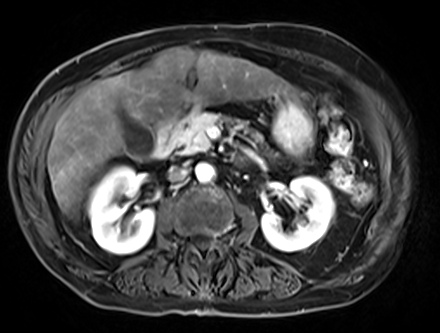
MRI abdomen, liver protocol, axial image.
T1 fat-sat after contrast, arterial phase.
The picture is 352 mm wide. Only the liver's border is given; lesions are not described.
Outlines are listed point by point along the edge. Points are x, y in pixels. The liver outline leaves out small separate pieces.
The outline of the liver runs through 173,52 209,52 222,58 241,60 280,79 287,85 287,88 264,90 239,100 198,101 188,105 182,110 173,112 160,120 149,120 144,118 139,113 131,110 127,103 120,98 117,103 117,122 122,135 122,147 116,153 110,156 105,156 94,166 75,192 70,207 65,210 55,193 52,181 54,139 55,131 59,124 67,113 82,98 100,85 115,78 127,77 137,72 144,71 154,61.